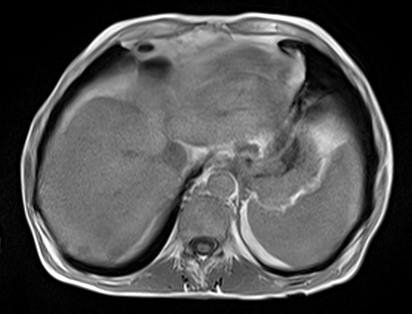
Hepatic MRI, in-phase and opposed-phase T1 at three levels of the liver.
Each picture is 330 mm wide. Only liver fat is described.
Image 1 of 6: In-phase T1.
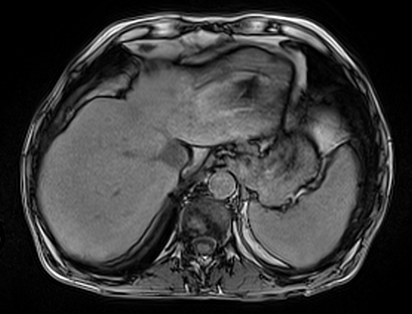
Image 2 of 6: T1 out-of-phase.
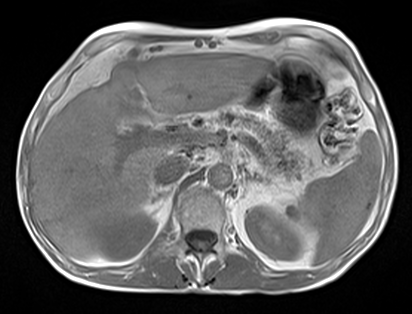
Image 3 of 6: T1 in-phase.
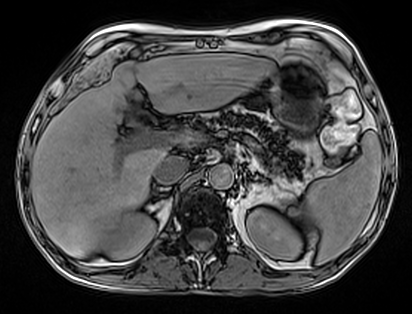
Image 4 of 6: Opposed-phase T1.
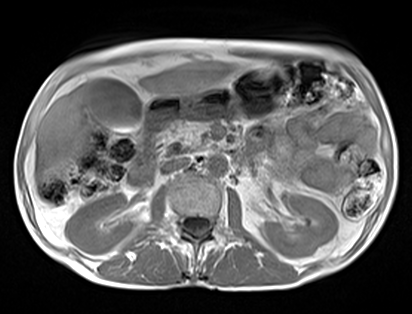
Image 5 of 6: In-phase T1.
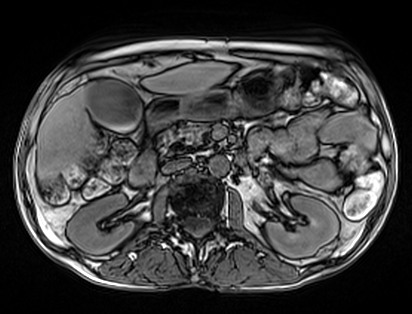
Image 6 of 6: Opposed-phase T1.
FINDINGS: The liver keeps its signal on the opposed-phase images.
Summary: No steatosis.